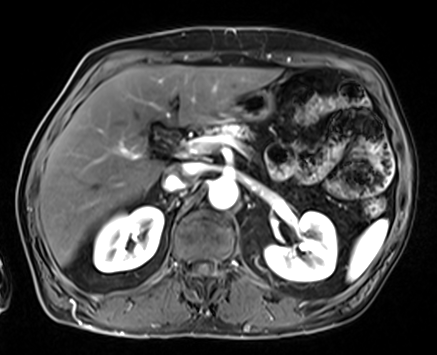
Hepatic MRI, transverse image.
T1 fat-sat after contrast, arterial phase.
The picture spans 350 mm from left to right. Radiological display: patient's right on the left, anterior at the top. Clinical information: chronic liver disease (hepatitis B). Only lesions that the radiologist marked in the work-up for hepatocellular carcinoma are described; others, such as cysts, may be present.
Conclusion: No hepatocellular carcinoma was diagnosed in this patient.
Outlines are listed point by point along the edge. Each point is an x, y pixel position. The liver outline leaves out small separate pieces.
The outline of the liver runs through 160,67 191,68 198,70 233,69 246,71 279,71 279,73 272,79 230,97 220,105 212,107 202,113 196,120 187,123 181,121 180,117 182,95 178,92 170,97 167,100 167,103 172,114 152,115 143,126 146,142 146,150 144,154 150,160 160,165 159,170 153,179 139,193 114,205 96,218 83,233 67,262 62,264 52,247 45,227 43,193 47,172 53,156 71,124 82,112 92,96 104,85 133,69.